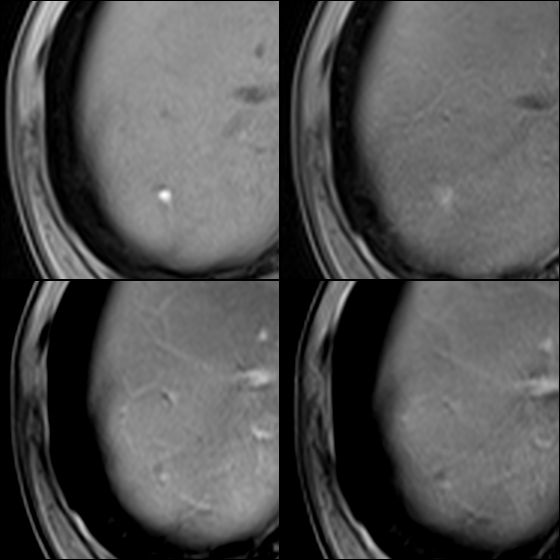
MRI of the liver with extracellular contrast, a panel of four enlarged axial views of the same region.
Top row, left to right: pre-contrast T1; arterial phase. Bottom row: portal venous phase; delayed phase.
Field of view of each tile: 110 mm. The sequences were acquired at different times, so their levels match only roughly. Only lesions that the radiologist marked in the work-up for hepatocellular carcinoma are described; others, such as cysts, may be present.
Findings: A nodule of 1.0 cm in segment VII is seen. It has high signal on pre-contrast T1. It is brighter than the liver in the arterial phase. It has nearly the same signal as the liver in the portal venous phase and shows no capsule. It shows washout in the delayed phase.
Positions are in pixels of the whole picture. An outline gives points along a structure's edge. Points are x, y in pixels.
Outline of the nodule on the portal venous phase tile: 160,464 170,474 166,481 156,477 156,468.
Summary: Nodule of 1.0 cm in segment VII. Major LI-RADS features recorded: arterial phase hyperenhancement and washout. Further features on the exam: blood products in the lesion. LR-5 (definitely HCC). HCC by imaging criteria.